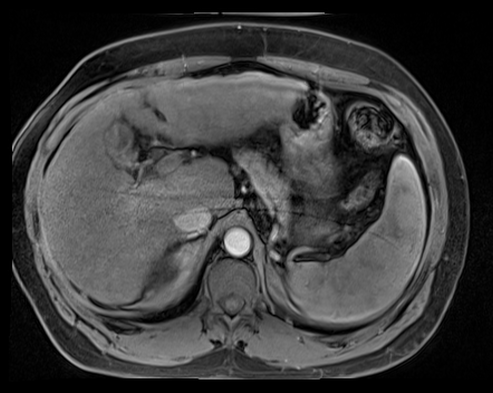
Liver MRI, axial slice.
Fat-suppressed T1, arterial phase.
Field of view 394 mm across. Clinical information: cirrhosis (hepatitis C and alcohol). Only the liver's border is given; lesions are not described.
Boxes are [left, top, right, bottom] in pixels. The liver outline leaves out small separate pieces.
The liver lies within [44, 73, 304, 302].